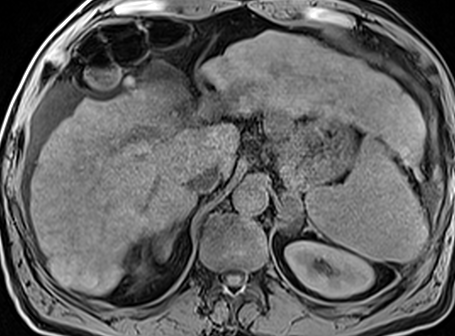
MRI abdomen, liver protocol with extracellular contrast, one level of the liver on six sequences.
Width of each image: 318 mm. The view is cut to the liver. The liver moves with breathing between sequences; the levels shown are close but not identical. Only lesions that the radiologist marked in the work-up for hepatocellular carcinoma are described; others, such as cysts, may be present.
Image 1 of 6: Pre-contrast T1 with fat suppression. A 16 mm segment 7 lesion has high signal on pre-contrast T1.
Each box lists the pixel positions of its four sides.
Position of the lesion: left=84, top=273, right=97, bottom=287.
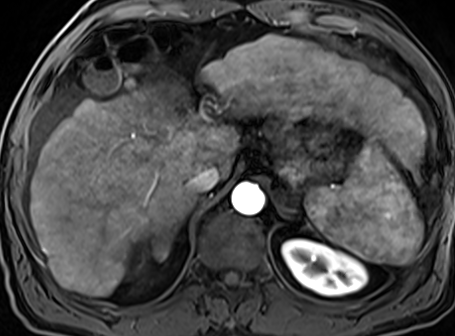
Image 2 of 6: Arterial phase, first of three in one breath-hold.
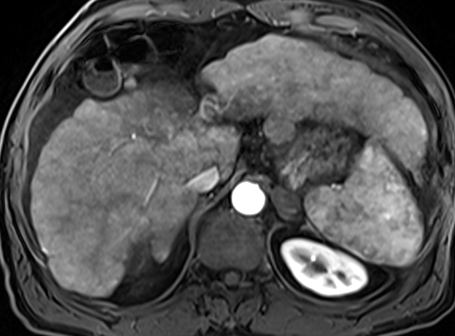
Image 3 of 6: Second of three arterial acquisitions.
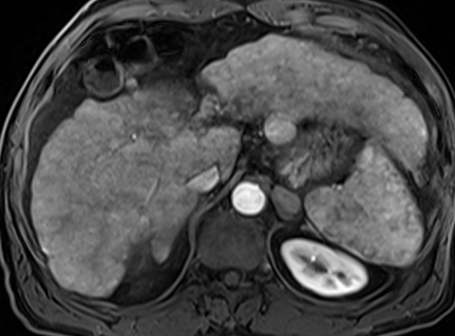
Image 4 of 6: Third of three arterial acquisitions. The lesion is brighter than the liver in the arterial phase. The lesion lies within left=82, top=272, right=97, bottom=289.
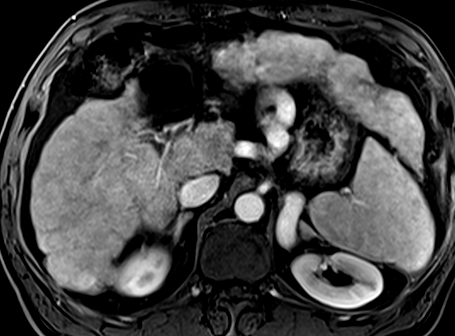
Image 5 of 6: T1 fat-sat after contrast, portal venous phase. The lesion remains hyperintense to the liver in the portal venous phase without washout and has no enhancing capsule. The lesion lies within left=77, top=270, right=96, bottom=289.
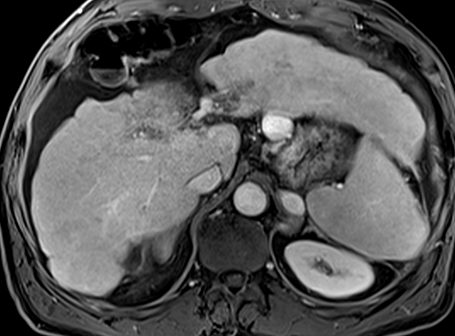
Image 6 of 6: Delayed phase T1 with fat suppression. The lesion is not visible in the delayed phase.
Conclusion: 16 mm lesion in segment 7. Major LI-RADS features recorded: arterial phase hyperenhancement. LI-RADS category LR-3 (intermediate probability of malignancy). Recorded as a presumed dysplastic nodule; not diagnosed as HCC.